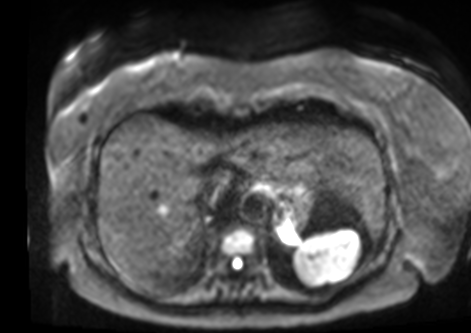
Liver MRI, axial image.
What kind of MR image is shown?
DWI at high b-value (b = 800).
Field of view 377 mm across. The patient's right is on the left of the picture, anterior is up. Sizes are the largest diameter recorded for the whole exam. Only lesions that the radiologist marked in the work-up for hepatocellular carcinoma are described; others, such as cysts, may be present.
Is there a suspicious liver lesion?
Lesion of 16 mm in segment 8. It has high signal on high b-value diffusion. This slice passes off its center.
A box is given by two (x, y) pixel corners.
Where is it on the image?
Position of the lesion: (158, 205)-(167, 214).
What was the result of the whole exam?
Recorded diagnosis: HCC.